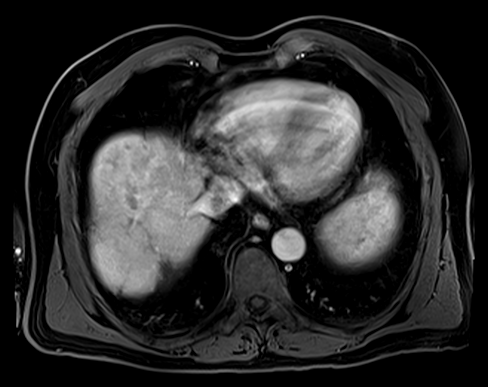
Liver MRI, axial image.
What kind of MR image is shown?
Fat-suppressed T1, portal venous phase.
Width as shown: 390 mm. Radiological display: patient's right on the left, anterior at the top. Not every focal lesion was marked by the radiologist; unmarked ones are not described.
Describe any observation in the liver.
This image shows a mass of 70 mm in segment 8. It is about isointense to the liver in the portal venous phase. The radiologist also recorded an enhancing capsule in the portal venous phase. Washout in the portal venous phase was recorded for this lesion and is subtle at most on this image.
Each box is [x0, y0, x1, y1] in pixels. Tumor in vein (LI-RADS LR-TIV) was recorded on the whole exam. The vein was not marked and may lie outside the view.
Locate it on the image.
The mass lies within [98, 141, 167, 216].
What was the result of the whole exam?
Recorded as hepatocellular carcinoma.